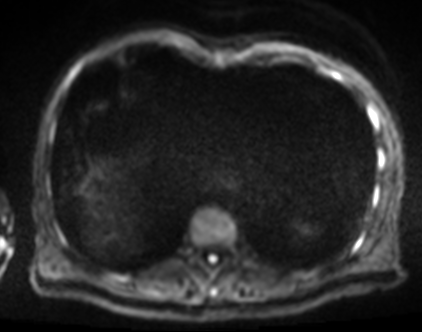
Hepatic MRI, diffusion-weighted, high b-value (b = 800), seven axial slices through the liver from superior to inferior.
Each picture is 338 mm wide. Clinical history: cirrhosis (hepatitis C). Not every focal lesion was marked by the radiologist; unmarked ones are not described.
Image 1
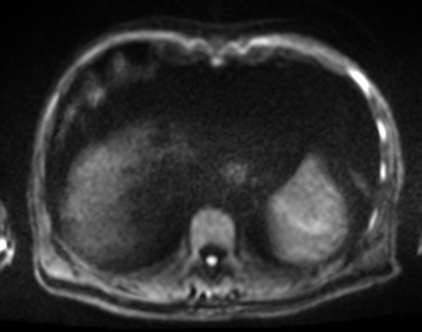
Image 2
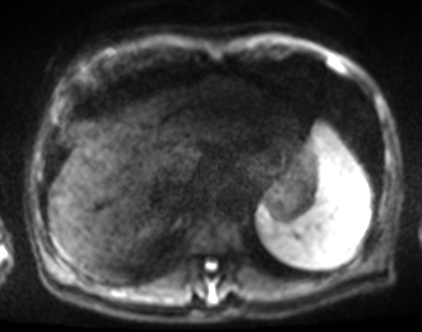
Image 3
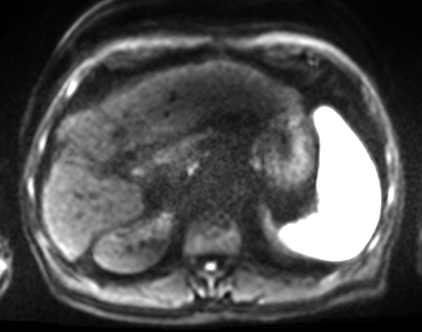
Image 4
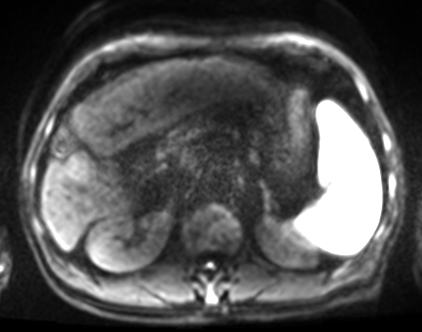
Image 5: A lesion of 29 mm in segment 5 is brighter than the liver on high b-value diffusion.
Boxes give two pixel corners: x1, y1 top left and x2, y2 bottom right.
Bounding box of the lesion: x1=67 y1=151 x2=93 y2=182.
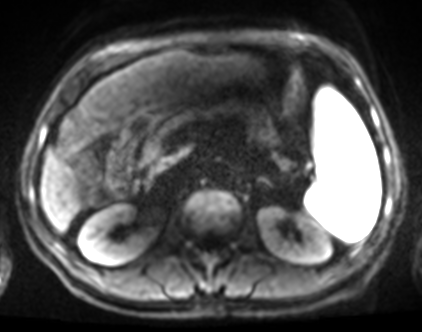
Image 6
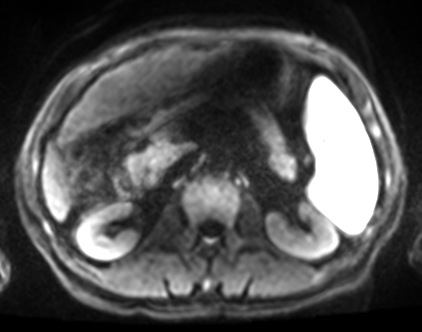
Image 7
One lesion marked on this exam: 29 mm lesion in segment 5, LR-5, biopsy-proven HCC. Recorded pattern: single tumor; Barcelona criteria: early stage. The radiologist recorded extensive cirrhotic distortion, a nodular contour and varices as a sign of portal hypertension.